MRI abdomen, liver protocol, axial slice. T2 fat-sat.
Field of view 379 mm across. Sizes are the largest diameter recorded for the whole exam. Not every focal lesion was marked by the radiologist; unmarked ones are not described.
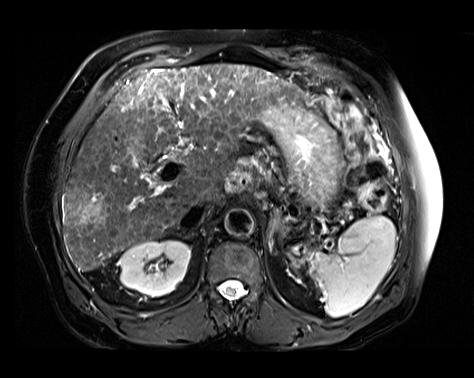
This image shows a 63 mm lesion in segments 5, 6, 7 and 8. It is hyperintense on T2. It is cut away from its widest part here.
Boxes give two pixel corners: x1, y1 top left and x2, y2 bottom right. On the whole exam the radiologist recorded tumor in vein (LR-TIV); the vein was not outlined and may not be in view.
Bounding box of the lesion: x1=64 y1=192 x2=107 y2=229.